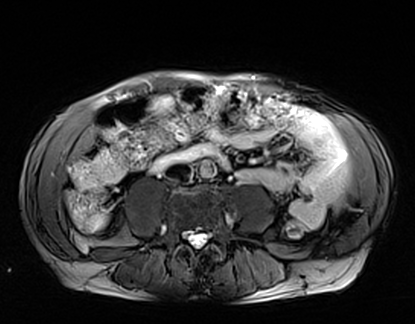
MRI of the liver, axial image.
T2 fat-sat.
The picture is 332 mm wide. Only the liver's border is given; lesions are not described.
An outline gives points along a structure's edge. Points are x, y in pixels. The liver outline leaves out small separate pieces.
The outline of the liver runs through (91, 126) (94, 126) (93, 143) (73, 160) (68, 161) (79, 144) (83, 134).